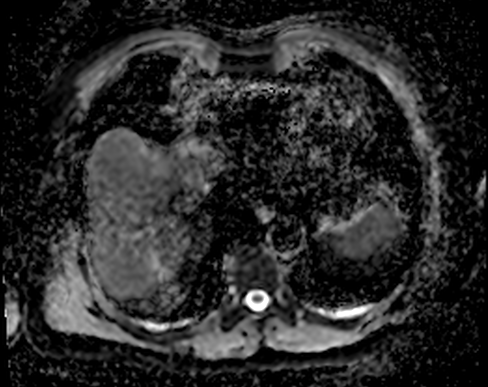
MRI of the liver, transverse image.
Apparent diffusion coefficient map.
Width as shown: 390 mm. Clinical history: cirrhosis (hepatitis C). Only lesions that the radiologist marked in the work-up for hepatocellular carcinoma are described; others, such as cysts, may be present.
Description: There is a 70 mm lesion in segment VIII. It is visible on the ADC map.
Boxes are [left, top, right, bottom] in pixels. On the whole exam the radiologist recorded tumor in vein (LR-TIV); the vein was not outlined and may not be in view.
Position of the lesion: [94, 136, 164, 200].